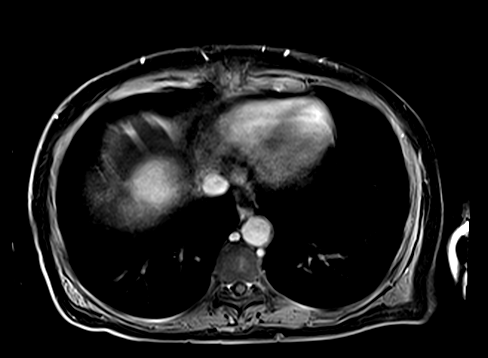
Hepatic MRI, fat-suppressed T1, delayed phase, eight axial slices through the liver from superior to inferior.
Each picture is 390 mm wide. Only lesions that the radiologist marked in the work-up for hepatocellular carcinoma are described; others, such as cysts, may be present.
1.
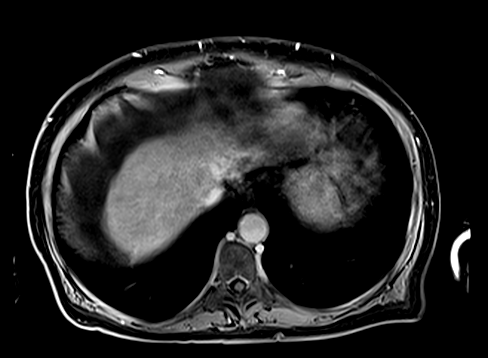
2.
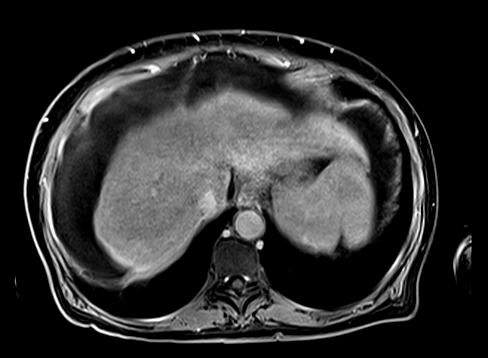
3.
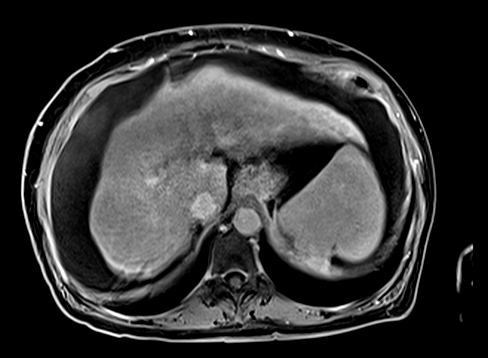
4.
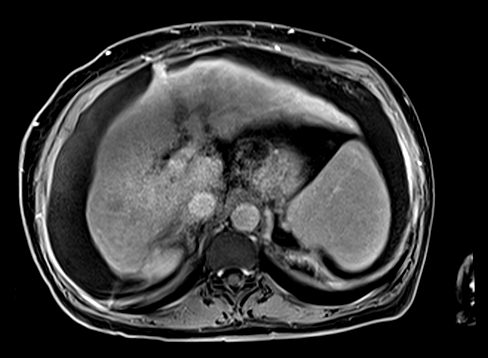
5. An observation of 15 mm in segment 6 shows washout in the delayed phase and shows no capsule. An observation of 18 mm in segment 3 is partly darker than the liver in the delayed phase (subtle washout) and has no enhancing capsule.
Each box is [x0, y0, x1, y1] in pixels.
The observation in segment 6 lies within [108, 197, 122, 209]. Position of the observation in segment 3: [203, 69, 216, 84].
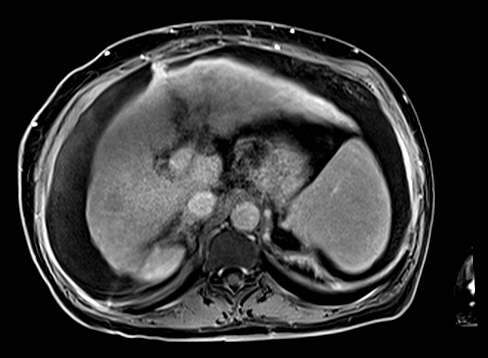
6. The observation in segment 6 is seen again. Bounding box of the observation in segment 6: [105, 194, 124, 211]. The observation in segment 3 is seen again. Bounding box of the observation in segment 3: [202, 69, 214, 80].
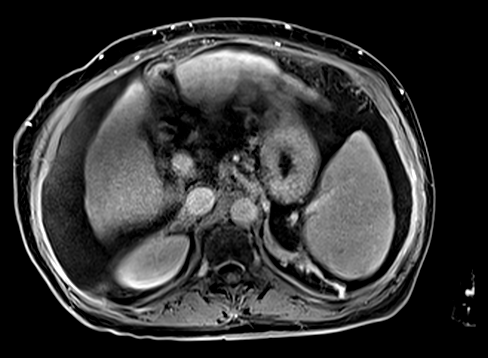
7.
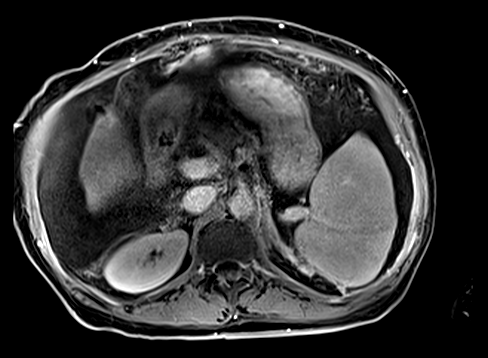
8.
Conclusion: Two lesions marked on this exam: 15 mm segment 6 observation, LR-5, HCC by imaging; 18 mm observation in segment 3, LR-5, HCC by imaging. Multiple tumors, early stage by the Barcelona criteria. The liver is cirrhotic. Background liver as recorded for the exam: moderate cirrhotic distortion, a nodular contour and varices as a sign of portal hypertension.